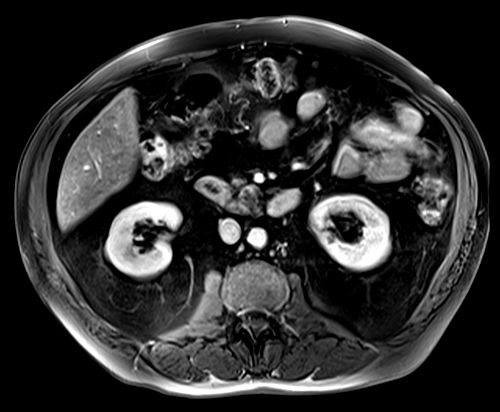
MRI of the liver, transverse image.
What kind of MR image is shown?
Portal venous phase T1 with fat suppression.
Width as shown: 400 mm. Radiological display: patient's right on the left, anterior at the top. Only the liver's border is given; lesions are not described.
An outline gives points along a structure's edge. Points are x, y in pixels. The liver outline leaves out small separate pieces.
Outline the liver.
The liver's border passes through (128, 85) (134, 93) (134, 121) (136, 123) (136, 172) (134, 174) (134, 178) (129, 184) (116, 192) (113, 192) (95, 206) (90, 206) (74, 220) (70, 220) (68, 228) (64, 231) (59, 225) (60, 160) (71, 141) (79, 134) (81, 128) (90, 119) (95, 110) (102, 107).